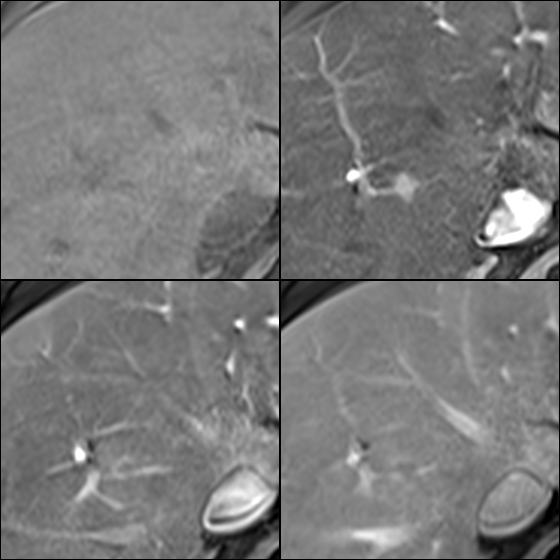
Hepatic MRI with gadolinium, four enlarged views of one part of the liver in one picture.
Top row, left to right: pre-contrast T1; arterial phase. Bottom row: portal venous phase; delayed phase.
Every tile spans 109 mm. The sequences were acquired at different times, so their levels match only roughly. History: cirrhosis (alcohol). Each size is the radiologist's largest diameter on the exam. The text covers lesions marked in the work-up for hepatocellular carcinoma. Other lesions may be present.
There is a 1.3 cm segment 8 lesion. It has nearly the same signal as the liver on pre-contrast T1. It shows arterial phase hyperenhancement. It is about isointense to the liver in the portal venous phase and is bordered by an enhancing capsule. It is darker than the liver in the delayed phase (washout).
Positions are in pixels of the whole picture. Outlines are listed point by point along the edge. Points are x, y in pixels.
Outline of the lesion on the pre-contrast T1 tile: (127, 180) (131, 182) (132, 188) (128, 196) (121, 196) (117, 189) (118, 183). Further features on the exam: fat in the lesion. LR-5, definitely HCC. HCC by imaging criteria.